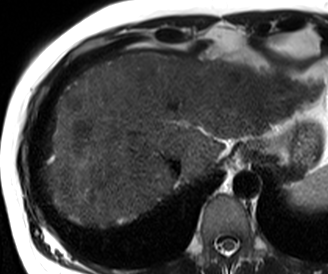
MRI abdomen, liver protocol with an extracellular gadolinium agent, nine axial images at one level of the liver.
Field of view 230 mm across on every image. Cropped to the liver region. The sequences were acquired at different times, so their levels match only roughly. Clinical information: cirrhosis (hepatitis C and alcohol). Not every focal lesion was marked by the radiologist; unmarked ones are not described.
(1/9) Single-shot T2 without fat suppression.
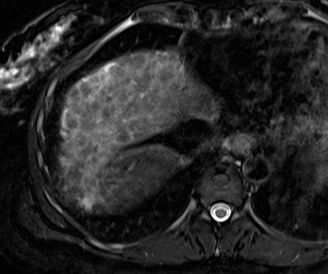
(2/9) Fat-suppressed T2. The 12 mm segment IV nodule has no correlate on T2.
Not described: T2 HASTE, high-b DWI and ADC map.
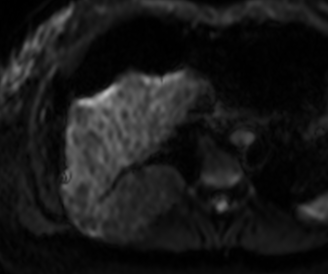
(3/9) Diffusion-weighted, low b-value, b50.
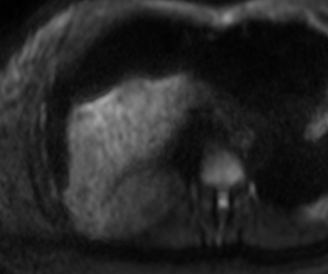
(4/9) Diffusion-weighted, high b-value (b = 600 s/mm²).
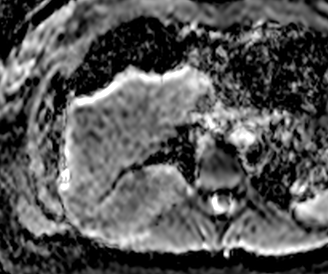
(5/9) ADC map.
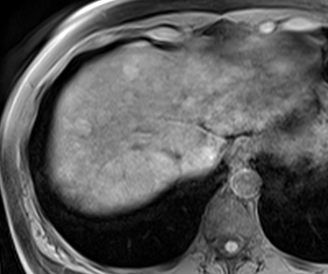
(6/9) Pre-contrast T1 with fat suppression. The nodule has high signal on pre-contrast T1.
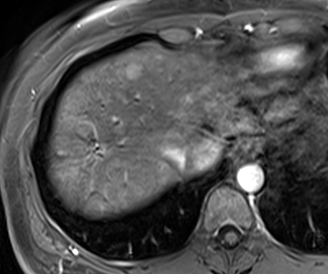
(7/9) Arterial phase T1 with fat suppression. The nodule is hyperenhancing in the arterial phase.
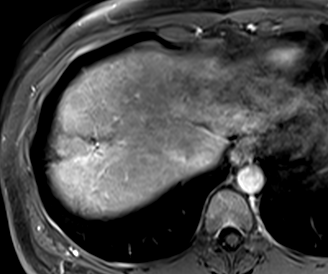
(8/9) T1 fat-sat after contrast, portal venous phase. The nodule is not visible in the portal venous phase.
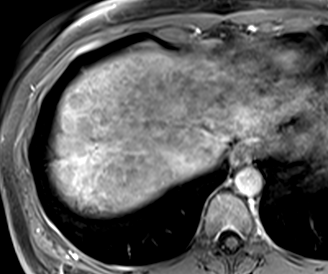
(9/9) Fat-suppressed T1, delayed phase. The nodule is not visible in the delayed phase.
Conclusion: 12 mm segment IV nodule. Major LI-RADS features recorded: arterial phase hyperenhancement. LI-RADS LR-3. The radiologist's working diagnosis was a dysplastic nodule.